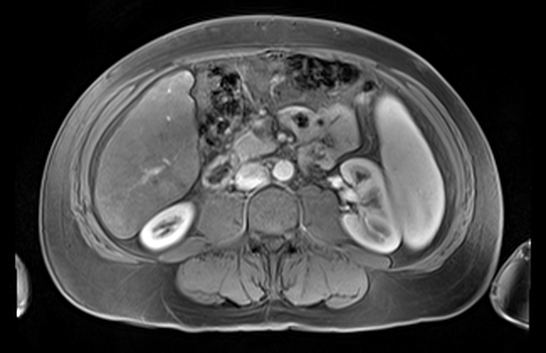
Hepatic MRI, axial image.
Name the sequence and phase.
T1 fat-sat after contrast, arterial phase.
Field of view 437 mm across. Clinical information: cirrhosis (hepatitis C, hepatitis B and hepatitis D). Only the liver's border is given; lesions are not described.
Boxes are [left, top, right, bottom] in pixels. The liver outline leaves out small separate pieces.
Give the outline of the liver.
Bounding box of the liver: [96, 72, 199, 239].